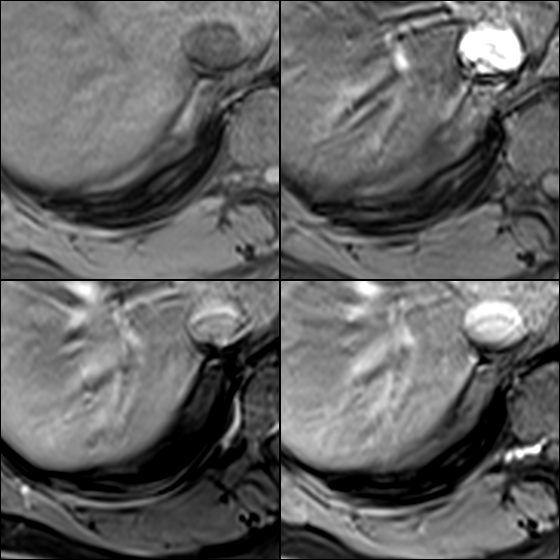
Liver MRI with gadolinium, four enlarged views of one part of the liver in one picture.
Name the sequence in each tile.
Top row, left to right: pre-contrast T1; arterial phase. Bottom row: portal venous phase; delayed phase.
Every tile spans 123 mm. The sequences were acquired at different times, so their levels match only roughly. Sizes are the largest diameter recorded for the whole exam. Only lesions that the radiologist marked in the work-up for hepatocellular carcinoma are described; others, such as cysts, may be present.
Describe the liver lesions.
This patient had no HCC. Known cirrhosis.